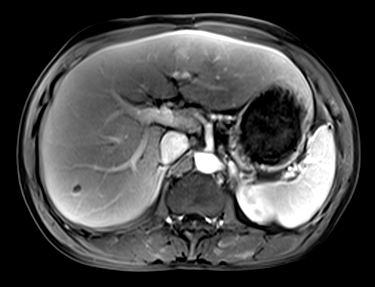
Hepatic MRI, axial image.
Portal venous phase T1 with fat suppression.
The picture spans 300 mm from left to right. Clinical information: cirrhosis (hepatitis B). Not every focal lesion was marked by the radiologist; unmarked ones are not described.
Findings: 14 mm lesion in segment V. It shows subtle washout in the portal venous phase and has no enhancing capsule. This slice passes off its center. A lesion of 12 mm in segment II is seen. It is brighter than the liver in the portal venous phase and shows no capsule. The radiologist also recorded washout in the portal venous phase, which is hard to see on this image.
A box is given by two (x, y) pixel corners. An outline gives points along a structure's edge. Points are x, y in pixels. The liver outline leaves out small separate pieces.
The lesion in segment V lies within (117, 118)-(125, 126). The lesion in segment II lies within (178, 49)-(187, 58).
Conclusion: Whole exam. The lesion in segment V: LR-5, HCC by imaging. The lesion in segment II: LR-5, HCC by imaging.
Liver outline: (186, 32) (224, 32) (228, 35) (233, 35) (246, 41) (252, 41) (255, 43) (271, 43) (275, 45) (287, 55) (291, 64) (297, 69) (307, 84) (309, 90) (309, 109) (293, 88) (290, 88) (282, 82) (268, 82) (257, 95) (243, 104) (240, 104) (233, 110) (211, 111) (204, 115) (204, 119) (189, 145) (164, 170) (156, 200) (136, 220) (130, 223) (116, 224) (114, 226) (92, 226) (90, 224) (81, 224) (68, 217) (55, 206) (47, 195) (46, 165) (44, 163) (44, 148) (43, 141) (41, 139) (43, 118) (58, 94) (59, 81) (62, 75) (80, 59) (123, 41) (142, 40) (156, 35) (184, 34).